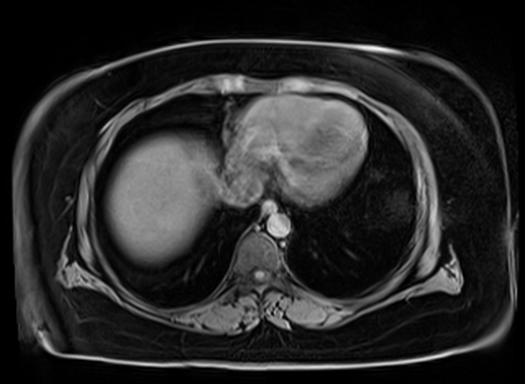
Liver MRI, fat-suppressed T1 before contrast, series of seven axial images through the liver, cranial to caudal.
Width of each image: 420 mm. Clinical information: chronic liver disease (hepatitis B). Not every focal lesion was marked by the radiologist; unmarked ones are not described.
1.
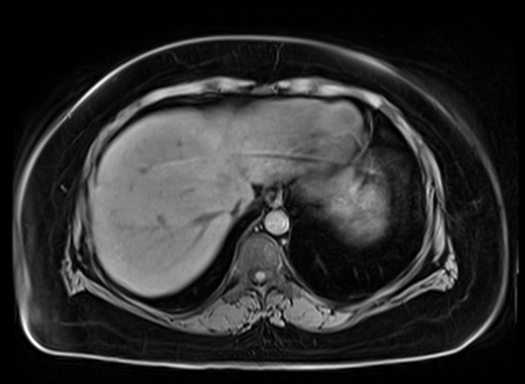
2.
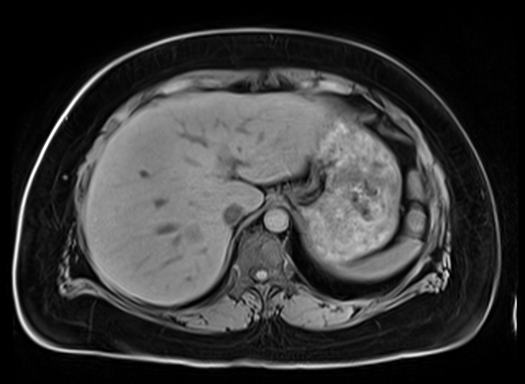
3. A 21 mm segment 7 lesion is hypointense on pre-contrast T1.
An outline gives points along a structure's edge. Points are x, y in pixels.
The outline of the lesion in segment 7 runs through 191,223 197,223 201,227 201,243 190,243 185,238 185,227.
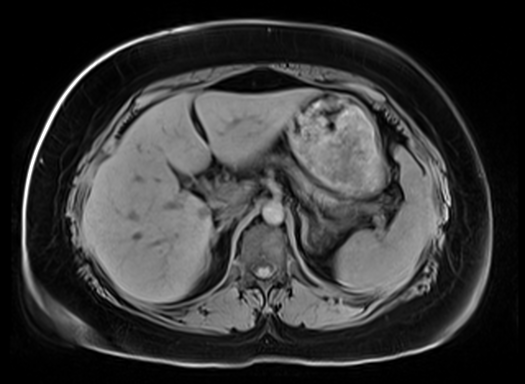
4. A 14 mm segment 5 lesion has low signal on pre-contrast T1. Outline of the lesion in segment 5: 200,207 207,207 209,209 209,215 205,219 201,219 199,217.
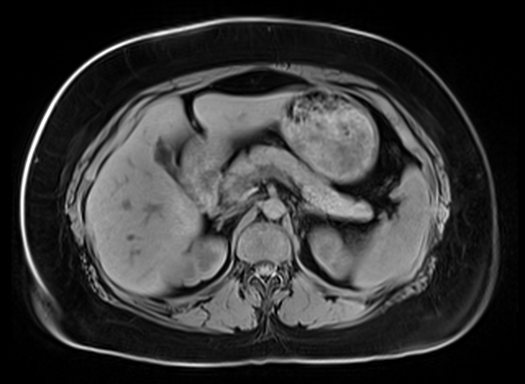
5.
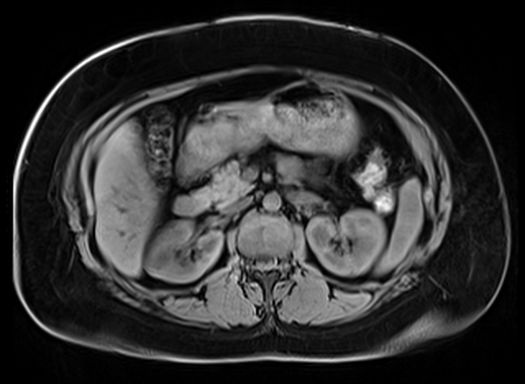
6.
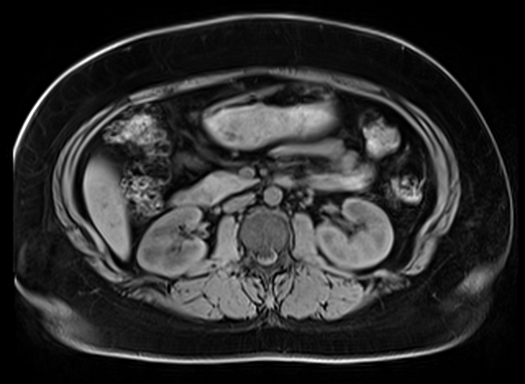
7.
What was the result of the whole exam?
Two lesions marked on this exam: lesion of 21 mm in segment 7, LR-5, biopsy-proven HCC; 14 mm segment 5 lesion, LR-2, hemangioma. Recorded pattern: single tumor; Barcelona criteria: early stage. Background liver as recorded for the exam: no cirrhotic distortion.